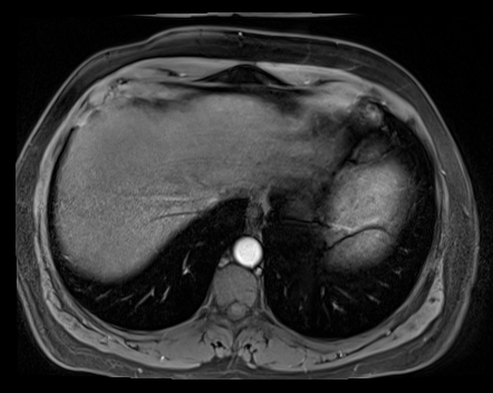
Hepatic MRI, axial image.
Fat-suppressed T1, arterial phase.
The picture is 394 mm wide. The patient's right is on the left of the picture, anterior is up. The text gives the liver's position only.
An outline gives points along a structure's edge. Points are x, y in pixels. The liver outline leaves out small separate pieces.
Liver outline: 150,102 204,102 233,107 238,111 247,113 262,124 270,127 281,137 283,144 283,164 267,171 250,175 216,193 208,199 197,212 194,213 193,217 180,230 157,248 138,266 112,274 93,273 87,270 75,258 68,250 65,243 65,236 63,233 62,192 63,149 71,134 77,131 88,120 103,111 109,105 117,103.